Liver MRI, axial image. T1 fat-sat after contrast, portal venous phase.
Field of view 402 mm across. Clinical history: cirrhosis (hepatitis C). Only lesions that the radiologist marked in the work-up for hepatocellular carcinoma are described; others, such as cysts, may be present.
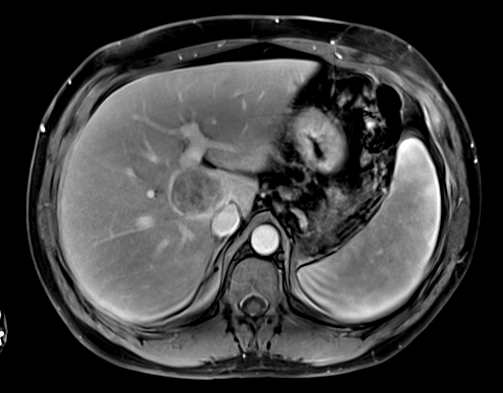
{"findings": "There is a 7.0 cm lesion in segment 1. It washes out in the portal venous phase and is bordered by an enhancing capsule. It is cut away from its widest part here.",
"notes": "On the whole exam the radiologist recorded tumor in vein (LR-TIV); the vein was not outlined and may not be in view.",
"impression": "Recorded diagnosis: HCC."}